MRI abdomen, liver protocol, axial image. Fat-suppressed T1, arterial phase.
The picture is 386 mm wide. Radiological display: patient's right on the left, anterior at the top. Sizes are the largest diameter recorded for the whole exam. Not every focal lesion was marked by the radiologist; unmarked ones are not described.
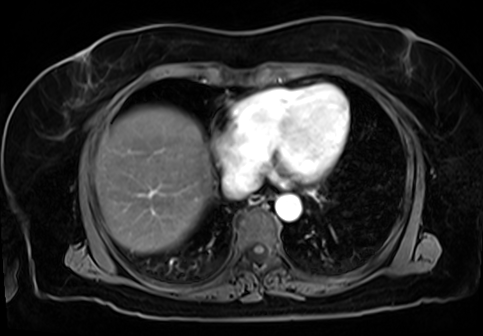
Summary: No hepatocellular carcinoma was diagnosed in this patient. No cirrhosis was recorded.
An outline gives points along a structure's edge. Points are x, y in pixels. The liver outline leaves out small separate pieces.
The outline of the liver runs through (160, 108) (172, 110) (184, 115) (199, 129) (210, 159) (210, 200) (193, 224) (190, 232) (174, 243) (158, 249) (133, 249) (127, 244) (121, 242) (115, 236) (104, 214) (98, 187) (99, 155) (107, 134) (123, 117) (135, 112) (157, 110).